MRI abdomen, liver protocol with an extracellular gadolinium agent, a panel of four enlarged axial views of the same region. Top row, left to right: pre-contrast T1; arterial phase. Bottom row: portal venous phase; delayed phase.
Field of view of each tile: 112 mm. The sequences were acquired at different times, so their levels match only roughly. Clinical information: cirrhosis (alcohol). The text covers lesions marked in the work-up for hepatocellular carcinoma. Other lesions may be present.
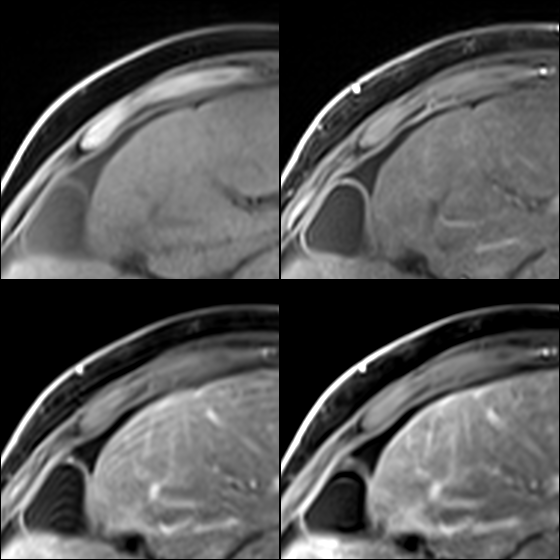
No hepatocellular carcinoma was diagnosed in this patient.